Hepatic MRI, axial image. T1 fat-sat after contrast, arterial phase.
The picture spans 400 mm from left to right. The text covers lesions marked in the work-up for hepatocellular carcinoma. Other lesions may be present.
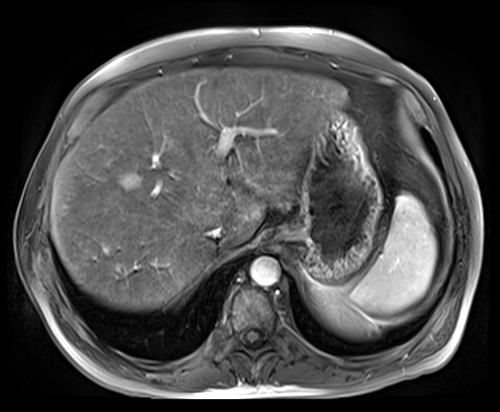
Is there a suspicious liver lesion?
This image shows a 17 mm segment 8 lesion. It enhances more than the liver in the arterial phase.
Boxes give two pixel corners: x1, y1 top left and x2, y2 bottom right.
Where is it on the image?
The lesion lies within x1=121 y1=174 x2=140 y2=189.